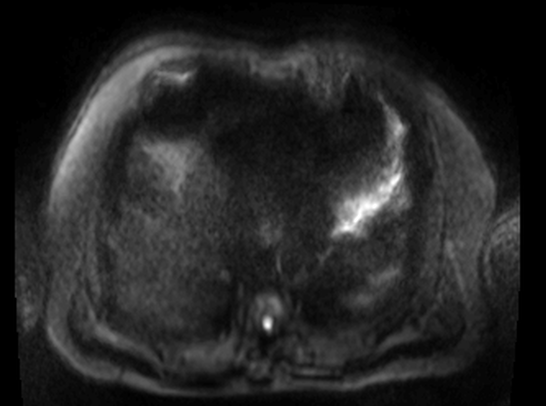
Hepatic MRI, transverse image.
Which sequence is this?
Diffusion-weighted, high b-value (b = 600 s/mm²).
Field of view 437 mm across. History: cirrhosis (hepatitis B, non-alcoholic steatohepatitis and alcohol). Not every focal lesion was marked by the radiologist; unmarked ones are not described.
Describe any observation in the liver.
No HCC was found on this exam.